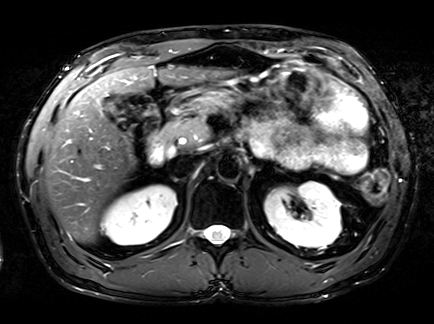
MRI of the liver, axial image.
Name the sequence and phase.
T2 fat-sat.
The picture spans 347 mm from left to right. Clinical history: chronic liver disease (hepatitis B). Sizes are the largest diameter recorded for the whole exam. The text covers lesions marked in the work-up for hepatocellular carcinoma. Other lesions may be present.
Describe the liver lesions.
No hepatocellular carcinoma was diagnosed in this patient.
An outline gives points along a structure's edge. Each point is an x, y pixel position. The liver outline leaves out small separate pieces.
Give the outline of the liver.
The liver's border passes through 129,69 149,70 152,77 152,84 150,86 136,89 108,88 99,96 100,112 127,142 129,150 133,156 133,160 118,178 117,182 108,193 100,207 97,223 95,225 96,237 93,242 89,242 80,239 66,224 53,202 47,182 49,154 57,128 79,93 93,82 103,77. A separate part of the liver in this plane: 162,70 194,70 237,73 226,76 222,79 190,81 184,84 169,84 165,83 161,78 160,73.